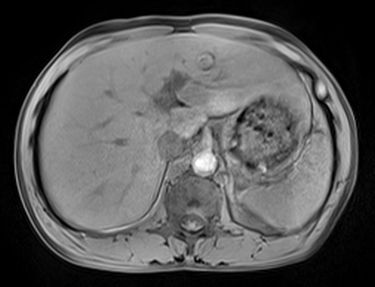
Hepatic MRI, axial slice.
Fat-suppressed T1 before contrast.
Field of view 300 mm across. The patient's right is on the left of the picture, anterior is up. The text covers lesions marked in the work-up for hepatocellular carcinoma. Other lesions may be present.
{"findings": "1.8 cm lesion in segment 2. It has nearly the same signal as the liver on pre-contrast T1.", "impression": "Reading of the full exam: LR-5, definitely HCC. HCC by imaging criteria."}